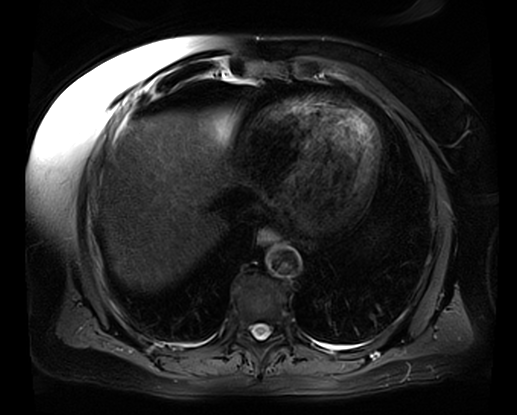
MRI of the liver, axial image.
Fat-suppressed T2.
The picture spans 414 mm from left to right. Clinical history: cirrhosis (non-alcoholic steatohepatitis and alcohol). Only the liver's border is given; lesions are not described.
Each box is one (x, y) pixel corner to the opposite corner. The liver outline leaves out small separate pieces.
Bounding box of the liver: (108, 116) to (225, 285).